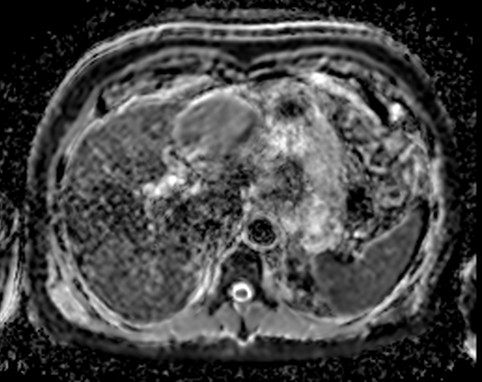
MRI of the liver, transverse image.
Apparent diffusion coefficient map.
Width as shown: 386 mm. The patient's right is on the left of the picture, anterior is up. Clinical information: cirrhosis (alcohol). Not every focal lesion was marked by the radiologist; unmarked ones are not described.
FINDINGS: A 6.2 cm lesion in segments 2 and 3 is seen. It is visible on the ADC map.
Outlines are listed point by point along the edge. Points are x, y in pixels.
The outline of the lesion runs through 211,99 231,99 255,114 253,131 238,150 205,152 195,150 180,140 182,117.
IMPRESSION: With all sequences, the radiologist's category is LI-RADS category LR-5 (definitely HCC). Diagnosed as hepatocellular carcinoma on imaging.